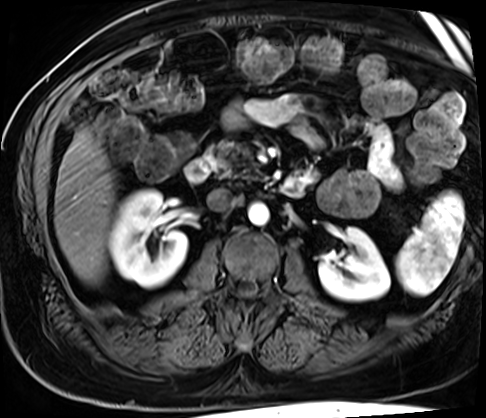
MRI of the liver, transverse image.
Fat-suppressed T1, arterial phase.
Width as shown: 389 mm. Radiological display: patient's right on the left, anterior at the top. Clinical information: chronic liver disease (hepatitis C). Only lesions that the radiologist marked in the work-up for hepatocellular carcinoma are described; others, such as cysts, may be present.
Conclusion: No HCC was found on this exam.
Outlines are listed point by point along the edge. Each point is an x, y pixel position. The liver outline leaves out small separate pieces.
Liver outline: (87, 128) (90, 128) (94, 132) (103, 148) (109, 164) (113, 186) (112, 208) (104, 241) (104, 271) (102, 277) (98, 281) (86, 280) (75, 269) (56, 231) (54, 216) (55, 192) (60, 167) (67, 151) (78, 135).